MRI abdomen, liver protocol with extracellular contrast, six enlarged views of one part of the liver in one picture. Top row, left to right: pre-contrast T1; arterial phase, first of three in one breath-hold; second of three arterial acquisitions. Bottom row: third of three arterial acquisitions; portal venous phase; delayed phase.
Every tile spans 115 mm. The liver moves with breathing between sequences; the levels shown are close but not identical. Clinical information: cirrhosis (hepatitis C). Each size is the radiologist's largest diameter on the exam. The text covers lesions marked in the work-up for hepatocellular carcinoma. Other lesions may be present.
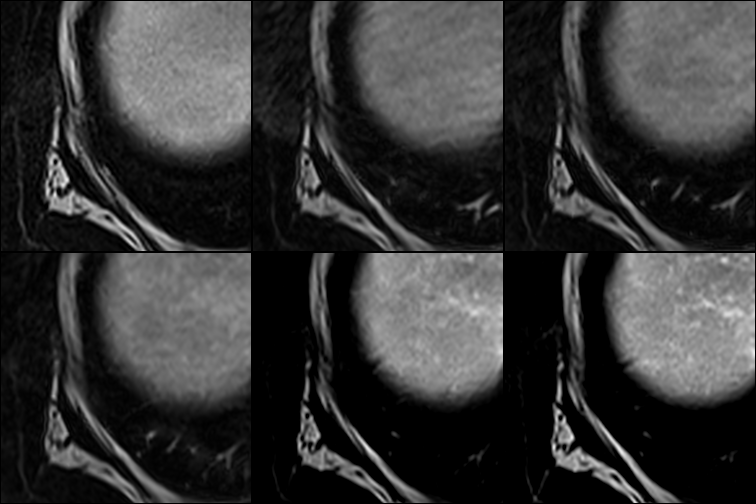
Impression: No HCC was found on this exam.